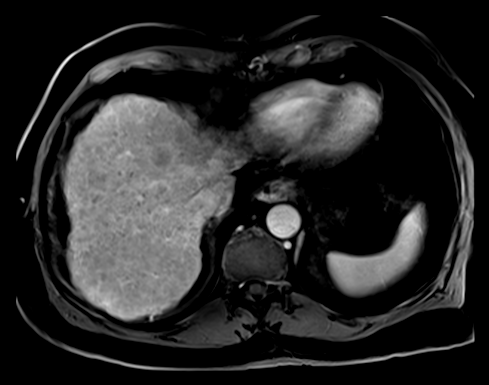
Liver MRI, transverse image.
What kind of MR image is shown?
T1 fat-sat after contrast, delayed phase.
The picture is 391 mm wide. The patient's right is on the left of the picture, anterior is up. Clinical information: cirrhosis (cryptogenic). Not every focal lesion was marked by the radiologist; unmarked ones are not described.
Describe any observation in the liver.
There is a lesion of 31 mm in segment IV. It washes out in the delayed phase. It is cut away from its widest part here. An enhancing capsule in the delayed phase was recorded for this lesion.
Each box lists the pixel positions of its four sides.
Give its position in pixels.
Position of the lesion: left=151, top=146, right=171, bottom=168.
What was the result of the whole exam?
On the whole exam it was read as LR-5 (definitely HCC). Diagnosed as hepatocellular carcinoma on imaging.